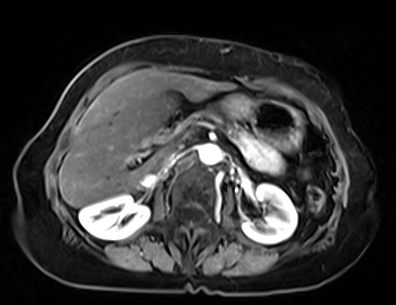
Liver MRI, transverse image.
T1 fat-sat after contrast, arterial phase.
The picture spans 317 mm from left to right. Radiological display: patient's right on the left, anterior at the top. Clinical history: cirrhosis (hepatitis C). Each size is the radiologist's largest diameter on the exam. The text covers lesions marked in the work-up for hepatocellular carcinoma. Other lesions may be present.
A mass of 32 mm in the liver is seen. It can be seen in the arterial phase. It is cut away from its widest part here. With all sequences, the radiologist's category is LR-5, definitely HCC. Biopsy showed moderately differentiated hepatocellular carcinoma.